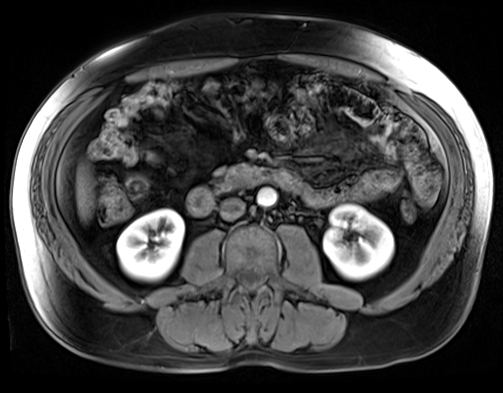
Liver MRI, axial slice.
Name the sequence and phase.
Fat-suppressed T1, arterial phase.
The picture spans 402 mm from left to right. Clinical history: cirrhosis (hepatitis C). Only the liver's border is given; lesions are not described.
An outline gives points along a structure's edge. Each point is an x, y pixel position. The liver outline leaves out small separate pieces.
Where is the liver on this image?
The liver's border passes through 85,165 90,170 92,183 91,210 87,217 80,214 77,203 77,173 78,170.